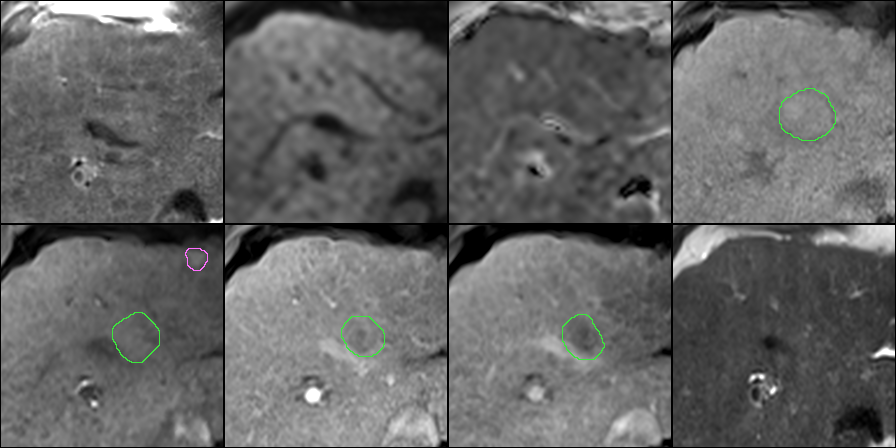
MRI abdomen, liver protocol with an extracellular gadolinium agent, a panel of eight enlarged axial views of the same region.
Top row, left to right: fat-suppressed T2; high-b DWI; ADC map; pre-contrast T1. Bottom row: arterial phase; portal venous phase; delayed phase; T2 HASTE.
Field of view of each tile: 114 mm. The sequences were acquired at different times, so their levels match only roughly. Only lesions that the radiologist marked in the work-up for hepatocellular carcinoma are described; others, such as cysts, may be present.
FINDINGS: A 31 mm mass in segment IV is seen. It has nearly the same signal as the liver on pre-contrast T1. It is brighter than the liver in the arterial phase. It shows washout in the portal venous phase. It is darker than the liver in the delayed phase (washout). It is not visible on T2, on high b-value diffusion or on the ADC map. An enhancing capsule was recorded for this lesion. There is no restricted diffusion. It is cut away from its widest part on these views.
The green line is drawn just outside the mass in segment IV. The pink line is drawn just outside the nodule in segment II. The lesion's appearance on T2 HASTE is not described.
Summary: Mass of 31 mm in segment IV. Major LI-RADS features recorded: arterial phase hyperenhancement, washout and an enhancing capsule. Also recorded: fat in the lesion. LR-5 (definitely HCC). HCC by imaging criteria. Another marked finding is a 10 mm segment II nodule (LR-3, presumed dysplastic nodule).